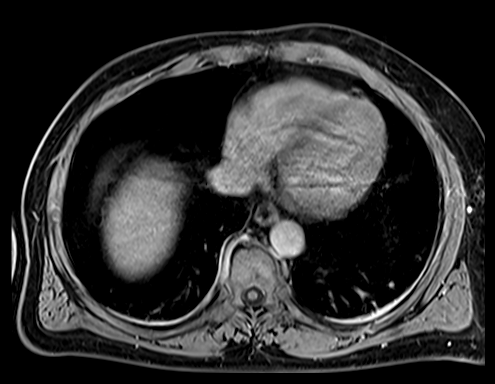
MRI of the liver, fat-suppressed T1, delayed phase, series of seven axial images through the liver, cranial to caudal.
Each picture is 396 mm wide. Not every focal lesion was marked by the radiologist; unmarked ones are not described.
Image 1 of 7
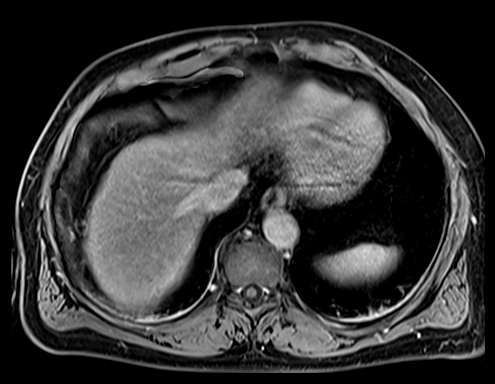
Image 2 of 7
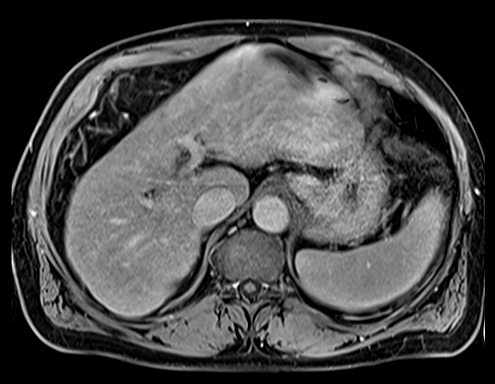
Image 3 of 7: A 21 mm segment 6 lesion has nearly the same signal as the liver in the delayed phase and has an enhancing capsule.
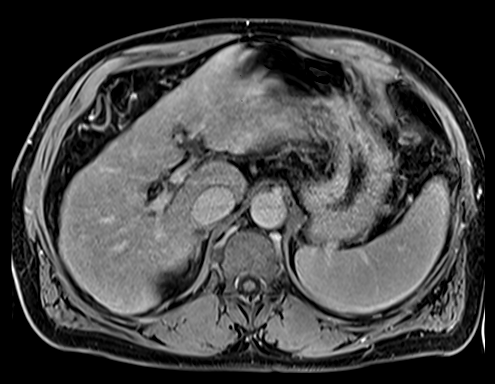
Image 4 of 7
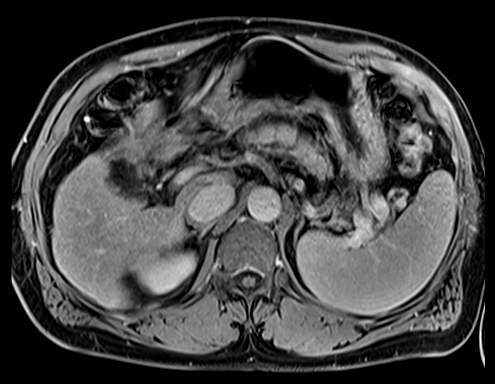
Image 5 of 7
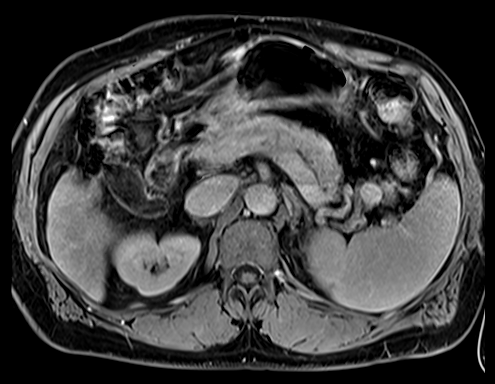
Image 6 of 7
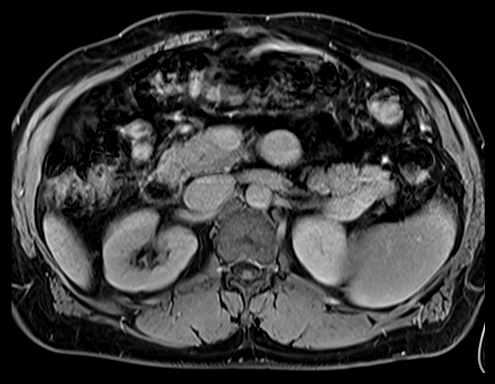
Image 7 of 7
Impression: Marked on the whole exam (one): 21 mm lesion in segment 6, LR-5, biopsy-proven HCC. Recorded pattern: single tumor; Barcelona criteria: early stage. Known cirrhosis. Background liver as recorded for the exam: moderate cirrhotic distortion and varices as a sign of portal hypertension.